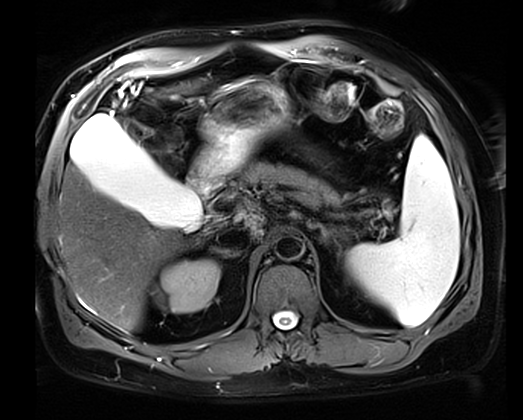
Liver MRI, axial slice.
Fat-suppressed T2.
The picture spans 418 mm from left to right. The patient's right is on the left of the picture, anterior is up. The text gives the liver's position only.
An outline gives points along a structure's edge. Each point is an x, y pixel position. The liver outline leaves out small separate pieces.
Liver outline: 70,165 72,165 78,174 80,174 85,185 91,191 104,195 120,207 141,215 146,222 155,229 175,230 180,236 189,239 193,246 189,251 172,257 158,268 153,276 152,282 141,297 142,318 137,330 121,327 110,321 97,306 83,295 73,279 66,260 66,242 64,240 63,232 64,196 66,194 67,181 69,179. Another part of it: 191,81 209,82 195,91 160,92 157,90 181,86.